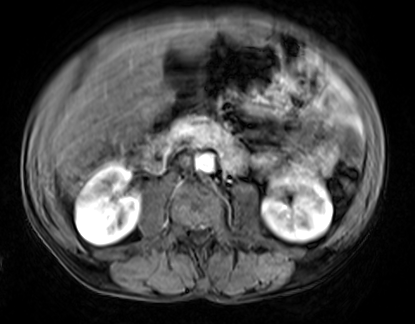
MRI abdomen, liver protocol, transverse image.
Arterial phase T1 with fat suppression.
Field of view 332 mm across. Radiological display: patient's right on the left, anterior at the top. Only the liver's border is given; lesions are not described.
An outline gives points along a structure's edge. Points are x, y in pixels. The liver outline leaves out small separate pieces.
The liver's border passes through (217, 30) (242, 30) (259, 34) (256, 38) (250, 41) (236, 41) (225, 33) (220, 33) (200, 51) (187, 50) (181, 43) (173, 43) (166, 46) (155, 57) (158, 76) (143, 90) (144, 99) (164, 97) (165, 101) (158, 107) (143, 109) (130, 119) (105, 128) (93, 140) (68, 157) (61, 160) (56, 159) (56, 136) (63, 118) (88, 84) (117, 57) (132, 48) (163, 37).